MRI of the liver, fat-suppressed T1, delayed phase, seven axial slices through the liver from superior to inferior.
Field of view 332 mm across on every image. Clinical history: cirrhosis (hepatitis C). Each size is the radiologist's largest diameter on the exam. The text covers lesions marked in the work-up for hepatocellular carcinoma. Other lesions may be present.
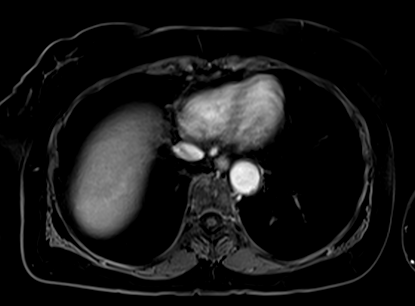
(1/7)
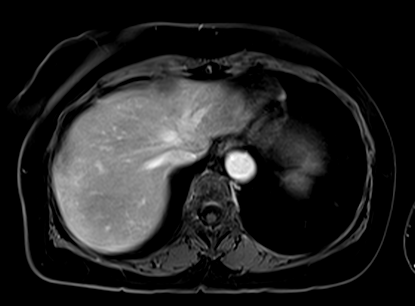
(2/7)
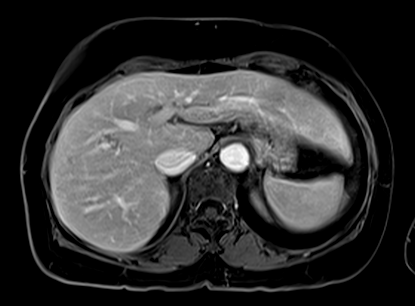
(3/7)
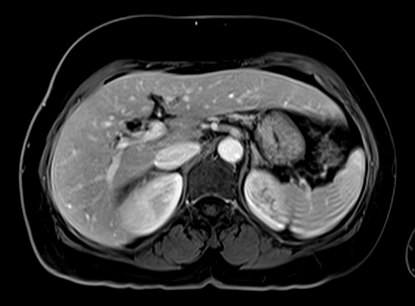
(4/7)
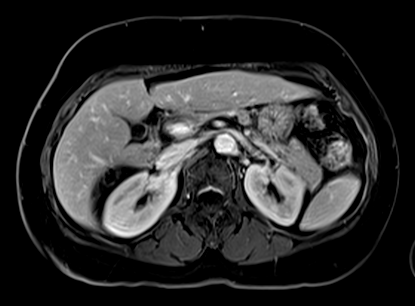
(5/7)
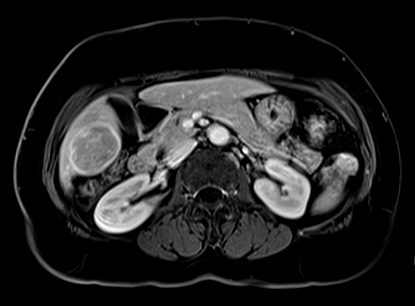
(6/7) A 47 mm segment 5 lesion is darker than the liver in the delayed phase (washout) and has an enhancing capsule.
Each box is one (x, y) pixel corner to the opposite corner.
Position of the lesion: (71, 123) to (119, 175).
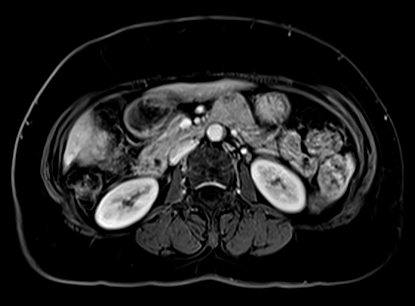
(7/7)
One lesion marked on this exam: 47 mm lesion in segment 5, LR-5, biopsy-proven HCC. Single tumor, early stage by the Barcelona criteria. The radiologist recorded mild cirrhotic distortion.